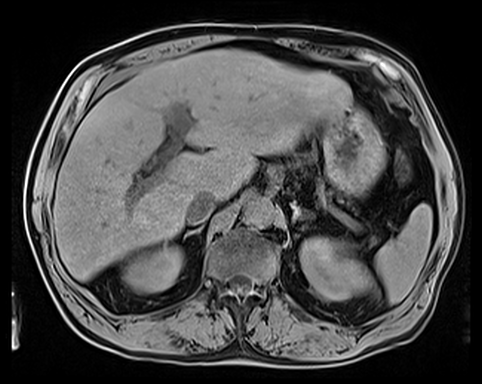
MRI abdomen, liver protocol, axial image.
Fat-suppressed T1 before contrast.
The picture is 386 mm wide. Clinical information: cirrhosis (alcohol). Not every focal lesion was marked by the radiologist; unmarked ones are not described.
No hepatocellular carcinoma was diagnosed in this patient.